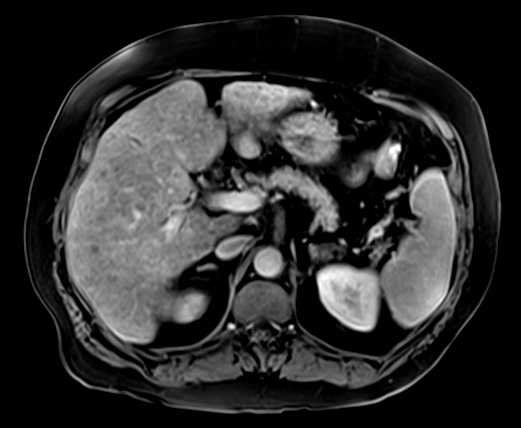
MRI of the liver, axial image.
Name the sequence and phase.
T1 fat-sat after contrast, delayed phase.
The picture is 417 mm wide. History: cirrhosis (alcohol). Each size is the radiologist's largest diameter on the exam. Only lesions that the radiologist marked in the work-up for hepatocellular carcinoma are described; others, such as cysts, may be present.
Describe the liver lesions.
This image shows an observation of 1.7 cm in segment 6. It is about isointense to the liver in the delayed phase and is bordered by an enhancing capsule. The radiologist also recorded washout in the delayed phase, which is at most subtle on this image. There is a 2.5 cm segment 3 observation. It is brighter than the liver in the delayed phase. It is cut away from its widest part here. The radiologist also recorded an enhancing capsule in the delayed phase. Washout in the delayed phase was recorded for this lesion but is not obvious on this image.
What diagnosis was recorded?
Whole exam. The observation in segment 6: LR-5, HCC by imaging. The observation in segment 3: LR-5, HCC by imaging.